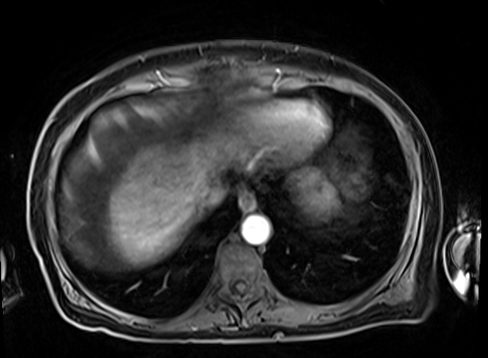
Liver MRI, axial image.
T1 fat-sat after contrast, arterial phase.
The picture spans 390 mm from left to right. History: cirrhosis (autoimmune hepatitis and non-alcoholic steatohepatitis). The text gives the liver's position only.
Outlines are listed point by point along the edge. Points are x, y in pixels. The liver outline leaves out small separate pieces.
Liver outline: (191, 135) (200, 137) (218, 153) (220, 159) (228, 170) (231, 178) (230, 185) (227, 191) (165, 250) (149, 262) (134, 262) (126, 257) (111, 239) (107, 225) (109, 192) (117, 183) (118, 173) (125, 159) (131, 153) (143, 147) (181, 139).